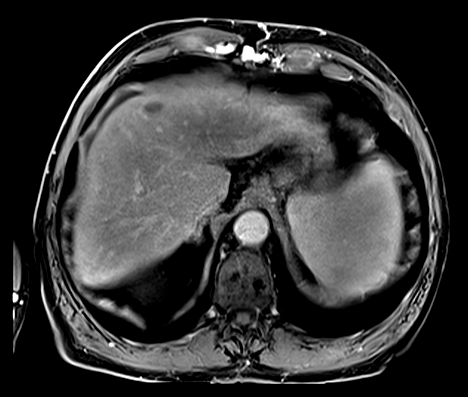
MRI of the liver, axial image.
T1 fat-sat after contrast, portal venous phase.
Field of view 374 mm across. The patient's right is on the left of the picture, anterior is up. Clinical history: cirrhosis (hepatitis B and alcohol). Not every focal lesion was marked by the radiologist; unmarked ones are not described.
Summary: No HCC was found on this exam.